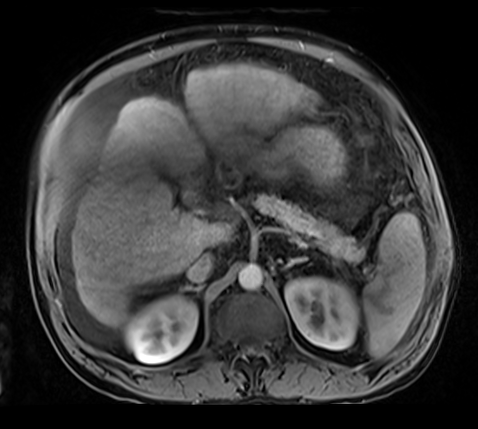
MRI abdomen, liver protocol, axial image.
T1 fat-sat after contrast, arterial phase.
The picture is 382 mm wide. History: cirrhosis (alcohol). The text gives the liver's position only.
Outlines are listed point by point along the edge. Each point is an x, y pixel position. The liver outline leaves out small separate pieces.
The outline of the liver runs through 142,102 160,103 169,109 176,111 183,118 187,128 202,149 201,158 188,168 179,168 171,158 167,157 154,157 151,159 152,170 165,191 169,209 173,213 189,216 206,227 222,227 225,229 225,233 208,244 202,251 182,267 170,273 156,275 146,280 133,280 128,282 124,286 124,317 118,319 106,318 98,315 92,309 81,291 76,254 77,235 80,228 83,209 100,182 109,157 110,149 120,126 121,119 127,110. Another part of it: 217,68 230,68 257,72 271,77 281,78 303,87 314,97 311,97 305,104 286,110 277,123 271,127 257,119 244,119 228,125 217,136 211,136 192,111 187,97 187,85 192,75.